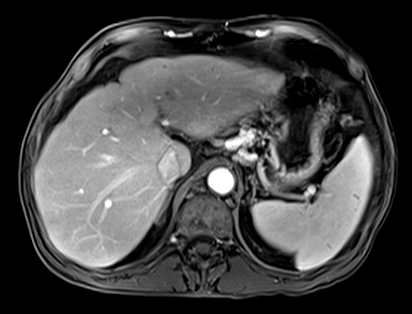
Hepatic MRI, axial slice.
T1 fat-sat after contrast, portal venous phase.
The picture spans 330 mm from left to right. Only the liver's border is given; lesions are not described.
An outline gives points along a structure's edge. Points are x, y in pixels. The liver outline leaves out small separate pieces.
The liver's border passes through (163, 56) (217, 56) (219, 58) (233, 58) (241, 61) (250, 61) (269, 65) (284, 73) (284, 87) (281, 93) (272, 101) (232, 120) (208, 137) (195, 142) (193, 145) (193, 153) (195, 155) (193, 157) (192, 166) (164, 201) (153, 226) (150, 227) (141, 239) (141, 242) (132, 250) (122, 264) (103, 267) (89, 266) (69, 255) (52, 232) (44, 225) (38, 215) (34, 197) (32, 195) (32, 177) (35, 171) (35, 159) (38, 152) (49, 138) (55, 124) (75, 101) (82, 99) (91, 90) (101, 84) (116, 81) (118, 72) (124, 66) (132, 62) (137, 62) (141, 59) (160, 58).